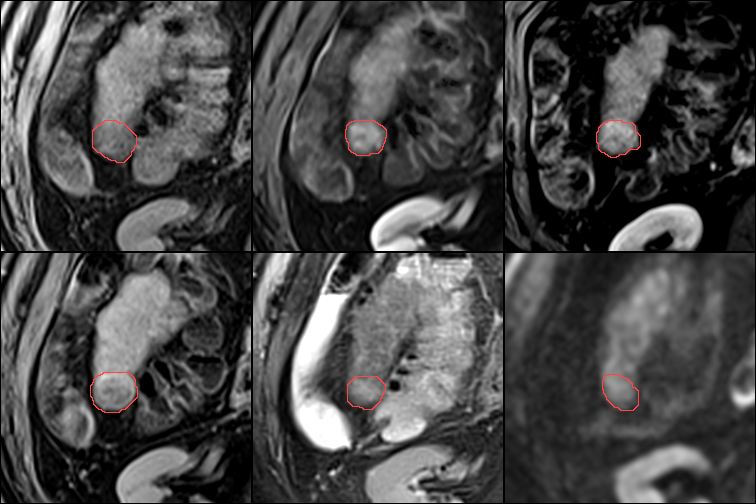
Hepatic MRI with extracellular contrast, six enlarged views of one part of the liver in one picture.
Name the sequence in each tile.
Tiles from left to right. Upper row: pre-contrast T1; arterial phase; portal venous phase. Lower row: delayed phase; fat-suppressed T2; high-b DWI.
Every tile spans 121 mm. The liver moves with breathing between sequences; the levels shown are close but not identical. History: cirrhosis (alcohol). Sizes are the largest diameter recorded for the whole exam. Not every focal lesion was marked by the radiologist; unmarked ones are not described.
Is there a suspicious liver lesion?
This image shows a 23 mm segment VI nodule. It is darker than the liver on pre-contrast T1. It is hyperenhancing in the arterial phase. It has nearly the same signal as the liver in the portal venous phase. It is darker than the liver in the delayed phase (washout). It is slightly brighter than the liver on T2. It is brighter than the liver on high b-value diffusion. The radiologist also recorded an enhancing capsule.
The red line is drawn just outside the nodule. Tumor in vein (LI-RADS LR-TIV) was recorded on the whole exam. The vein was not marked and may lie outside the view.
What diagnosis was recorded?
23 mm segment VI nodule. Recorded as hepatocellular carcinoma.